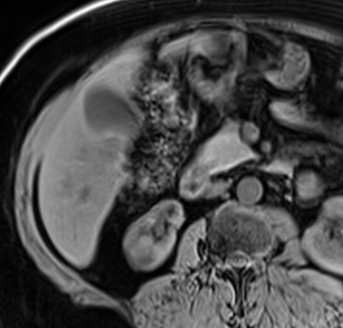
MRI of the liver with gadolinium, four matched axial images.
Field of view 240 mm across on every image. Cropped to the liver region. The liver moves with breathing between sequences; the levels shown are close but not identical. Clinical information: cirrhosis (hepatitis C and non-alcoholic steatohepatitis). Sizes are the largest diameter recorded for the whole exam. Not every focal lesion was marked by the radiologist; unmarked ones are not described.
1. Unenhanced T1 fat-sat. An 18 mm segment V nodule is hypointense on pre-contrast T1.
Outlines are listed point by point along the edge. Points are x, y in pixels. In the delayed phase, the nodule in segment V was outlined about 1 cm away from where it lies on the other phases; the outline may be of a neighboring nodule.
The outline of the nodule runs through 102,151 111,151 115,153 117,155 117,160 112,165 103,163 99,157 99,154.
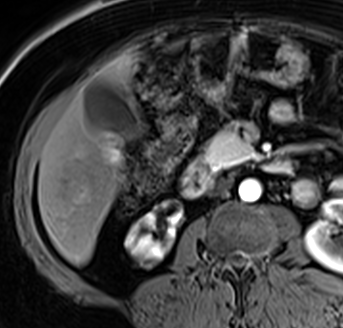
2. Fat-suppressed T1, arterial phase. The nodule enhances more than the liver in the arterial phase. The outline of the nodule runs through 104,149 119,151 121,156 120,163 118,165 109,165 102,158 102,152.
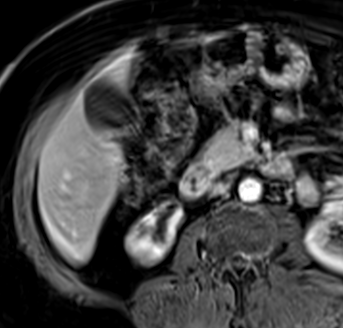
3. Portal venous phase T1 with fat suppression. The nodule stays brighter than the liver in the portal venous phase (no washout) and shows no capsule. Outline of the nodule: 111,154 117,155 121,160 121,167 118,171 113,169 106,162 106,159.
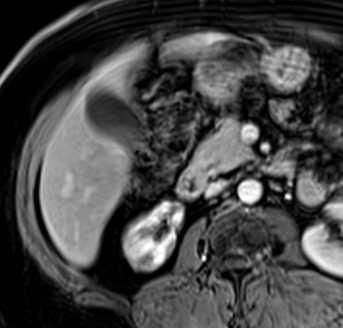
4. Fat-suppressed T1, delayed phase. The nodule has nearly the same signal as the liver in the delayed phase. The outline of the nodule runs through 115,152 123,153 126,156 126,159 124,161 116,161 112,157 112,153.
Major LI-RADS features recorded: arterial phase hyperenhancement and washout. LI-RADS category LR-5 (definitely HCC). HCC by imaging criteria.